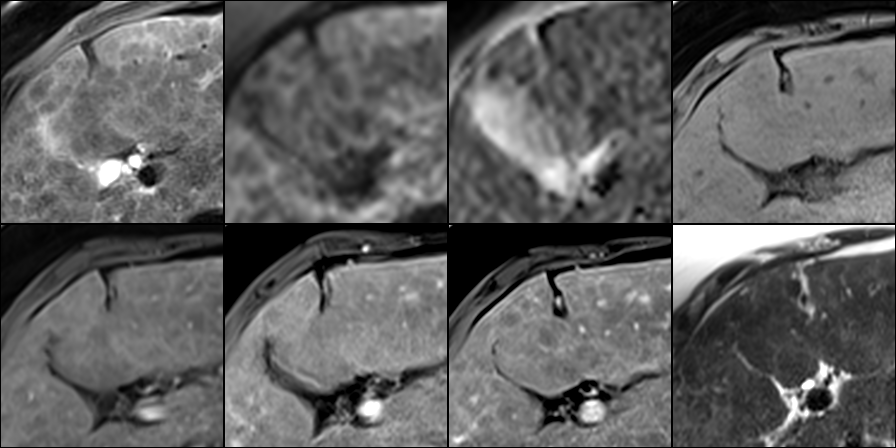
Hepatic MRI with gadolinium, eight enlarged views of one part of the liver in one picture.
Tiles from left to right. Upper row: fat-suppressed T2; high-b DWI; ADC map; pre-contrast T1. Lower row: early post-contrast T1; portal venous phase; delayed phase; T2 HASTE.
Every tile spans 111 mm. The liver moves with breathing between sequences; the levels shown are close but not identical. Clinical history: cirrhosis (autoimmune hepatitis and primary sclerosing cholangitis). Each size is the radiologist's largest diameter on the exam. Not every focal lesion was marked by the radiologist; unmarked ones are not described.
Conclusion: This patient had no HCC.